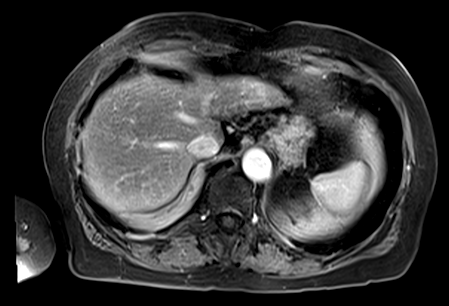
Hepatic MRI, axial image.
Fat-suppressed T1, portal venous phase.
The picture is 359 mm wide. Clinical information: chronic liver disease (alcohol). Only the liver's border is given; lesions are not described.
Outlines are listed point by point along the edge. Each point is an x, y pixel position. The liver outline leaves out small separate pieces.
Liver outline: (135, 71) (189, 71) (195, 74) (211, 75) (213, 77) (257, 78) (290, 88) (293, 91) (296, 91) (301, 96) (301, 99) (283, 107) (264, 108) (249, 116) (230, 120) (223, 129) (224, 150) (210, 161) (205, 162) (202, 160) (193, 169) (189, 179) (175, 197) (158, 211) (113, 212) (98, 199) (96, 194) (89, 188) (83, 178) (83, 165) (81, 163) (81, 126) (95, 99) (112, 83).